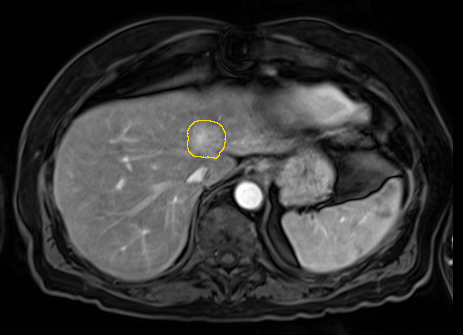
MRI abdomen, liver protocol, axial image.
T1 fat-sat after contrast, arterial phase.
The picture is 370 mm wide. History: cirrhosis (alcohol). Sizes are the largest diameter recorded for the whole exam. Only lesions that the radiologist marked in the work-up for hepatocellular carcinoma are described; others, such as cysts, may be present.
{"findings": "There is an observation in segments 2 and 4. It enhances more than the liver in the arterial phase.",
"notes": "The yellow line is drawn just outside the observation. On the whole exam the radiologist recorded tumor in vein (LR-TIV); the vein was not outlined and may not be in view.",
"impression": "Biopsy: well differentiated hepatocellular carcinoma."}